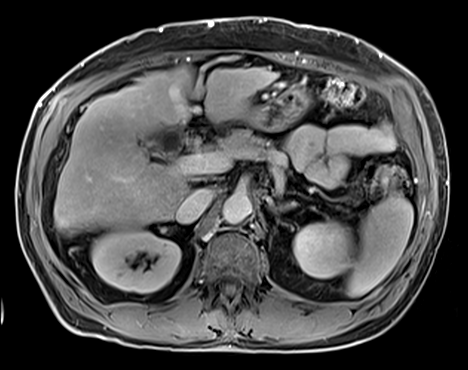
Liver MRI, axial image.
Fat-suppressed T1, delayed phase.
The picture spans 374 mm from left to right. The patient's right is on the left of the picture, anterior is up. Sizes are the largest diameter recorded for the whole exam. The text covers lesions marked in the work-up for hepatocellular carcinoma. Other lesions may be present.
{"findings": "This image shows a 1.0 cm segment 6 nodule. It shows no washout in the delayed phase and has no enhancing capsule.",
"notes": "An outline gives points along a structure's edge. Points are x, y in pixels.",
"position": "The outline of the nodule runs through 101,206 99,212 93,212 94,207.", "impression": "With all sequences, the radiologist's category is LR-2 (probably benign). Final label: hemangioma."}